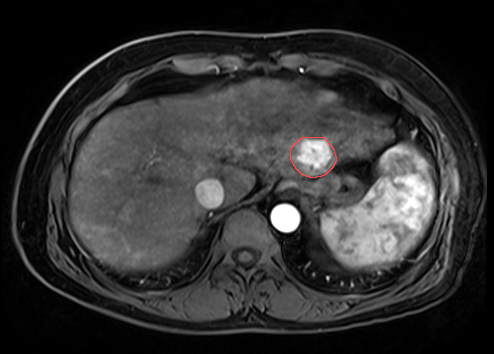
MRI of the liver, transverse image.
Fat-suppressed T1, arterial phase.
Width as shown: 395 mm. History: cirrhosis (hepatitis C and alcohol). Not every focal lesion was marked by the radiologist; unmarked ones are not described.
Description: This image shows a mass of 37 mm in segment II. It is hyperenhancing in the arterial phase.
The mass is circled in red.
Summary: With all sequences, the radiologist's category is LI-RADS category LR-5 (definitely HCC). HCC by imaging criteria.